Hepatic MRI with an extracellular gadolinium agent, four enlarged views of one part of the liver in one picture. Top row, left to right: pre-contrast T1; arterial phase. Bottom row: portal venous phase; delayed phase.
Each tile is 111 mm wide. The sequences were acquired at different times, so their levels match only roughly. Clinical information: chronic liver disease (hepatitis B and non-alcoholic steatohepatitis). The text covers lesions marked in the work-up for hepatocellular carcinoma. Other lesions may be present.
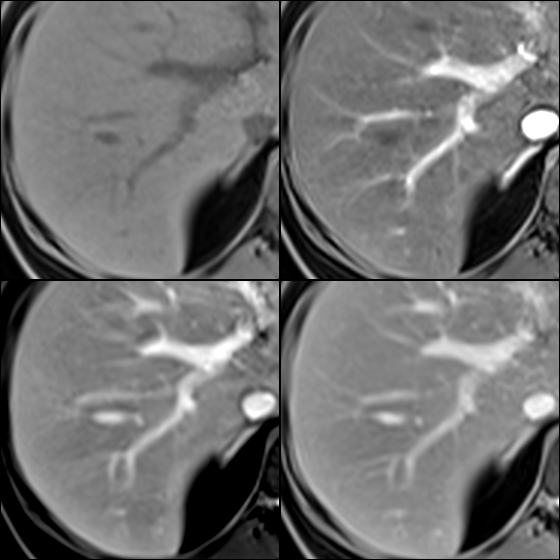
{"impression": "No hepatocellular carcinoma was diagnosed in this patient."}